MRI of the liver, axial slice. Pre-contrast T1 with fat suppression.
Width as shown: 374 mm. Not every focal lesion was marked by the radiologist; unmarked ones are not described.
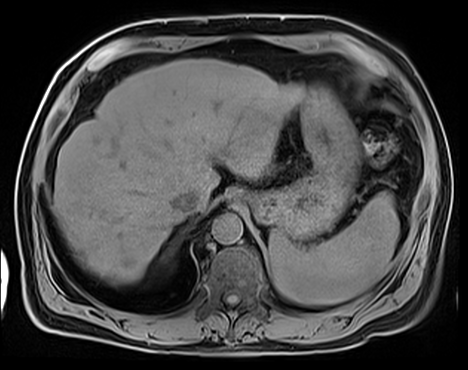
This image shows a 1.2 cm segment 8 nodule. It is darker than the liver on pre-contrast T1. There is a nodule of 1.5 cm in segment 7. It is hypointense on pre-contrast T1. This slice passes off its center.
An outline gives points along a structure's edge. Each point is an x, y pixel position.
Outline of the nodule in segment 8: (93, 136) (101, 136) (101, 141) (99, 144) (93, 144). The outline of the nodule in segment 7 runs through (124, 258) (132, 259) (134, 262) (133, 266) (125, 266) (121, 262). Whole exam. The nodule in segment 8: LR-2, hemangioma. The nodule in segment 7: LR-2, hemangioma.